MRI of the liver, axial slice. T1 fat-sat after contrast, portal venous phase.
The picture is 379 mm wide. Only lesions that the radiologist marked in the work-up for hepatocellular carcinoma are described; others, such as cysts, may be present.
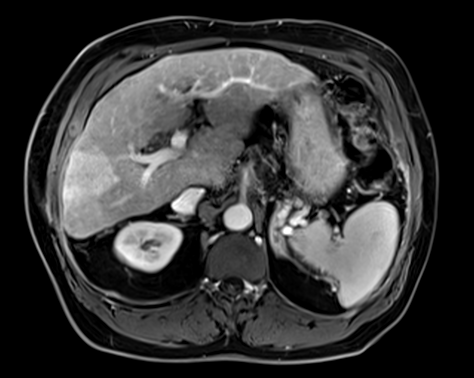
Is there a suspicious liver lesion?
This image shows a lesion of 63 mm in segments V, VI, VII and VIII. It remains hyperintense to the liver in the portal venous phase without washout and shows no capsule.
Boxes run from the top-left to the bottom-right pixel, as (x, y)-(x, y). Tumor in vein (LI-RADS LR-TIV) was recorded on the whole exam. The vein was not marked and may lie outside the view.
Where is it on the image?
The lesion lies within (63, 150)-(117, 203).
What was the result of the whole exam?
Tissue diagnosis: HCC.